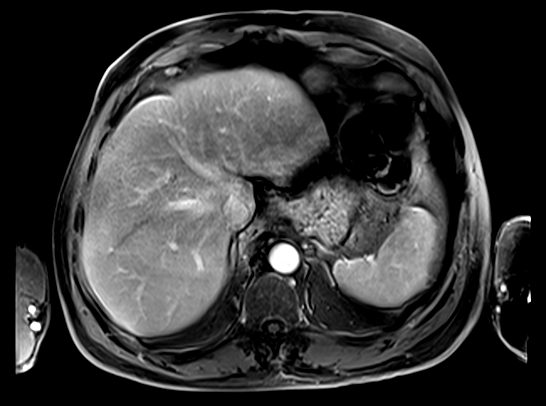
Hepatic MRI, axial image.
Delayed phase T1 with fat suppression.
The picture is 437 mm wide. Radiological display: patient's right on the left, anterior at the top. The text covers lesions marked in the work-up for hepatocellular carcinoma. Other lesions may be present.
No HCC was found on this exam. Background: cirrhosis.